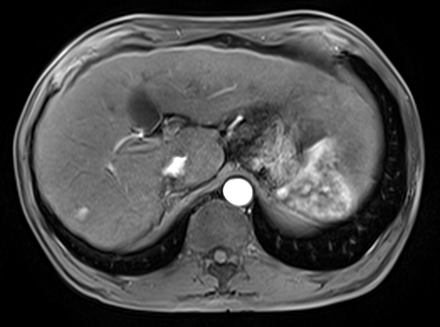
MRI of the liver, transverse image.
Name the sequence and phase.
Fat-suppressed T1, arterial phase.
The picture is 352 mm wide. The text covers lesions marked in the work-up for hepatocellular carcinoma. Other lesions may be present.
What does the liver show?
A 1.5 cm segment VII lesion is seen. It enhances more than the liver in the arterial phase.
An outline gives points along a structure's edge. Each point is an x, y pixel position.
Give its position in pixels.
The outline of the lesion runs through 79,208 88,208 88,212 83,220 76,219.
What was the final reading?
Reading of the full exam: LI-RADS LR-5. HCC by imaging criteria.